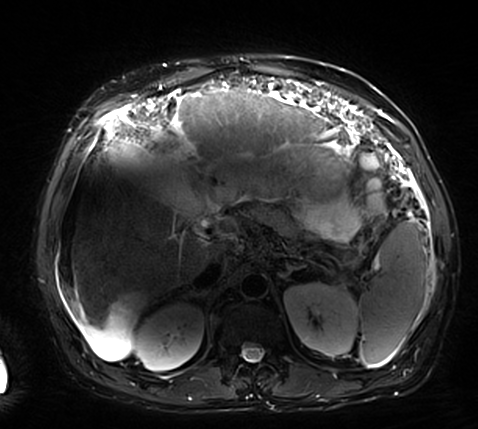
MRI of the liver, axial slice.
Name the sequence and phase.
T2 fat-sat.
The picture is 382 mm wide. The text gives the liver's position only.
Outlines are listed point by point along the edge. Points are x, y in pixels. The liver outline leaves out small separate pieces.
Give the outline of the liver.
The liver's border passes through (102, 168) (111, 172) (117, 180) (124, 181) (133, 186) (156, 206) (178, 220) (175, 228) (175, 239) (178, 246) (190, 261) (183, 277) (178, 282) (171, 285) (126, 286) (118, 291) (111, 300) (103, 319) (97, 318) (90, 313) (85, 298) (82, 295) (81, 287) (77, 281) (76, 268) (76, 247) (79, 231) (81, 229) (82, 213) (87, 203) (93, 183). Another part of it: (212, 95) (243, 95) (245, 97) (255, 97) (273, 105) (282, 106) (311, 119) (314, 122) (315, 130) (309, 135) (290, 138) (257, 151) (234, 152) (220, 157) (206, 154) (198, 146) (195, 138) (190, 133) (185, 123) (182, 107) (184, 103) (189, 100) (199, 97) (210, 97).